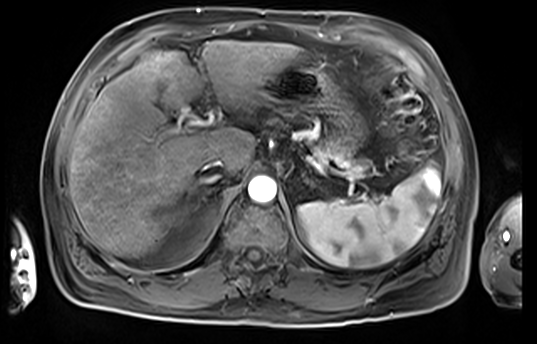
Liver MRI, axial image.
Fat-suppressed T1, arterial phase.
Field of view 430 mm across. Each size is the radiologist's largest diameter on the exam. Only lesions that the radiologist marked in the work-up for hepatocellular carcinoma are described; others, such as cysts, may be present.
Findings: This image shows a lesion of 34 mm in segment V. It is about isointense to the liver in the arterial phase. The radiologist also recorded arterial phase hyperenhancement, which is hard to see on this image.
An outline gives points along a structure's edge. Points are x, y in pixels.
The outline of the lesion runs through (136, 148) (152, 148) (160, 153) (163, 158) (163, 165) (159, 177) (154, 177) (150, 180) (141, 180) (128, 174) (126, 165) (127, 155).
Impression: On the whole exam it was read as LR-5 (definitely HCC). Biopsy showed well differentiated hepatocellular carcinoma.